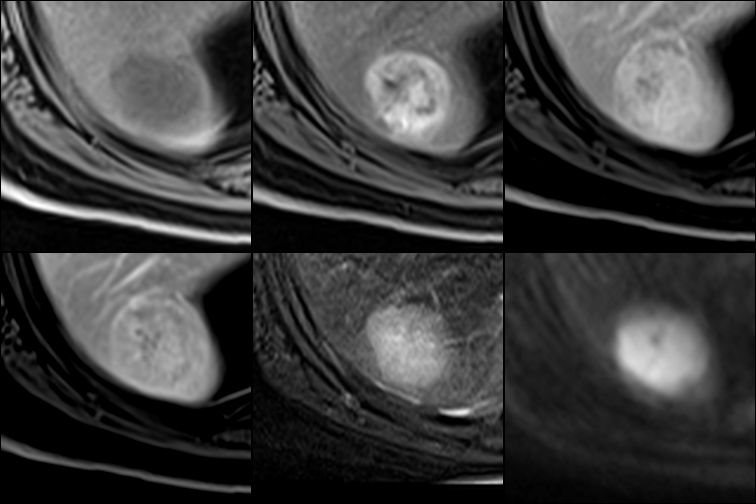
Hepatic MRI with gadolinium, a panel of six enlarged axial views of the same region.
Top row, left to right: pre-contrast T1; arterial phase; portal venous phase. Bottom row: delayed phase; fat-suppressed T2; high-b DWI.
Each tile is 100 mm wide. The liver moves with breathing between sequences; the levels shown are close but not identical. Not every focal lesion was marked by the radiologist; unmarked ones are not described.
Findings: This image shows a 5.0 cm observation in segments VI and VII. It has low signal on pre-contrast T1. It is hyperenhancing in the arterial phase. It remains hyperintense to the liver in the portal venous phase without washout. It remains hyperintense to the liver in the delayed phase without washout. It has high signal on T2. It is much brighter than the liver on high b-value diffusion. The radiologist also recorded an enhancing capsule.
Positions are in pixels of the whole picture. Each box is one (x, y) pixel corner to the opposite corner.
On the pre-contrast T1 tile, the observation lies within (115, 55) to (204, 138). On the portal venous phase tile, the observation lies within (612, 50) to (701, 139).
Summary: 5.0 cm observation in segments VI and VII. Major LI-RADS features recorded: arterial phase hyperenhancement and an enhancing capsule. Further features on the exam: necrosis. LR-5, definitely HCC. Diagnosed as hepatocellular carcinoma on imaging.